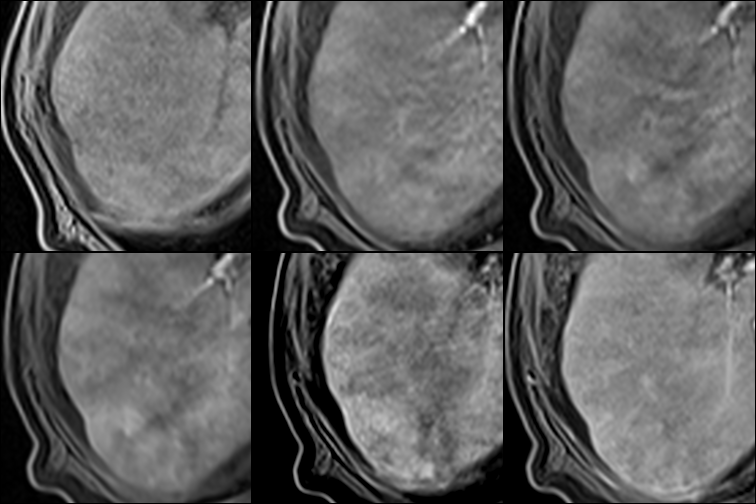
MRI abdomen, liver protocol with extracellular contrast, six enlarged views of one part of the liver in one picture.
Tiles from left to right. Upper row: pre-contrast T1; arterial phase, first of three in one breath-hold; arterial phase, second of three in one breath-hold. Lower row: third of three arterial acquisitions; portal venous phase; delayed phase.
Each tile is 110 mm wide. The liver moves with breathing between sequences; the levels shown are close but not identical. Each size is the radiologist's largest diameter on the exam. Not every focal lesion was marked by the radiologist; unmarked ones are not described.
Description: This image shows a 13 mm segment 7 lesion. It enhances more than the liver in the arterial phase. It stays brighter than the liver in the portal venous phase (no washout) and has no enhancing capsule. It is partly darker than the liver in the delayed phase (subtle washout). It cannot be told from the liver on pre-contrast T1.
Summary: 13 mm segment 7 lesion. LI-RADS LR-5. Tissue diagnosis: moderately differentiated HCC.